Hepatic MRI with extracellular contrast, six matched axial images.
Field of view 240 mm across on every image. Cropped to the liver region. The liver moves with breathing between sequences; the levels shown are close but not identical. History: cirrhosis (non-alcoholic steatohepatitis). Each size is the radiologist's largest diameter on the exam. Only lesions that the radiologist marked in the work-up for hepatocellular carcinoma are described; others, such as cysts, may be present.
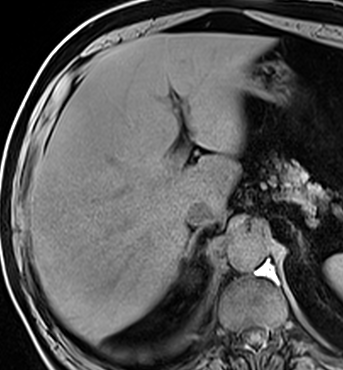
Image 1: Unenhanced T1 fat-sat.
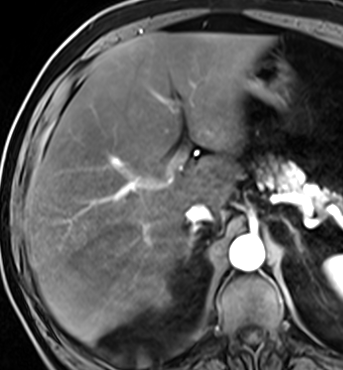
Image 2: T1 fat-sat after contrast, arterial phase.
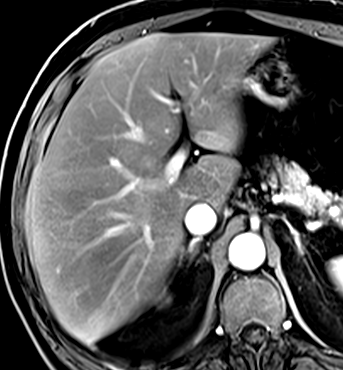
Image 3: T1 fat-sat after contrast, portal venous phase.
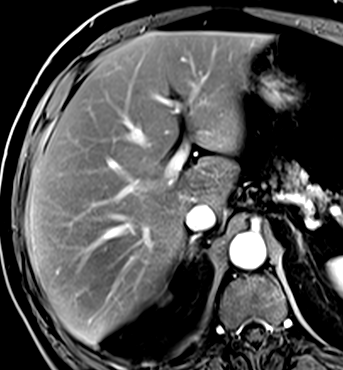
Image 4: Delayed phase T1 with fat suppression.
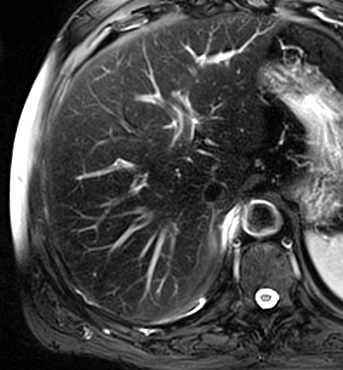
Image 5: Fat-suppressed T2.
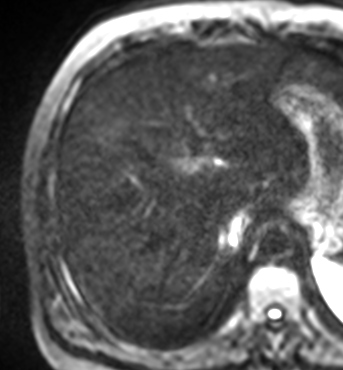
Image 6: DWI at high b-value (b = 800).
Conclusion: This patient had no HCC.